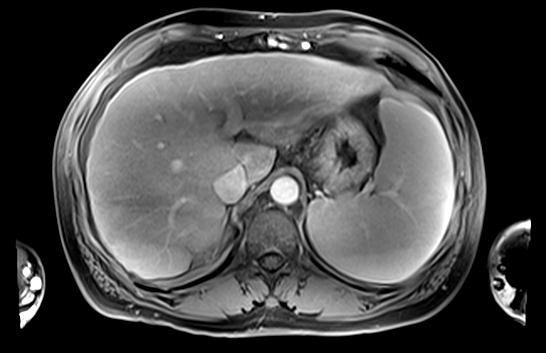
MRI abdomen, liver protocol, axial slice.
T1 fat-sat after contrast, portal venous phase.
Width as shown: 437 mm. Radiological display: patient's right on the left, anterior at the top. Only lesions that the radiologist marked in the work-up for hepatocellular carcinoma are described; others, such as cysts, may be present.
{"findings": "A nodule of 13 mm in segment 7 is seen. It is about isointense to the liver in the portal venous phase and has an enhancing capsule. The radiologist also recorded washout in the portal venous phase, which is at most subtle on this image.", "impression": "Reading of the full exam: LR-5 (definitely HCC). HCC by imaging criteria."}